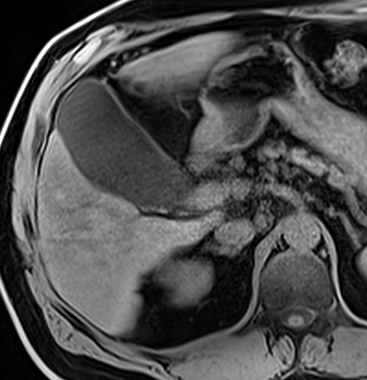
MRI abdomen, liver protocol with extracellular contrast, eight matched axial images.
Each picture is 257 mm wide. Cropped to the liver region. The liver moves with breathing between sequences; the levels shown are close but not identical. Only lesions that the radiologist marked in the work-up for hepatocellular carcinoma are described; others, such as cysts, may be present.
Image 1 of 8: Fat-suppressed T1 before contrast. A lesion of 2.1 cm in segment VI is about isointense to the liver on pre-contrast T1.
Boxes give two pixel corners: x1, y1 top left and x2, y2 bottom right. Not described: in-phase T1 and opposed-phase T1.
Position of the lesion: x1=74 y1=253 x2=94 y2=267.
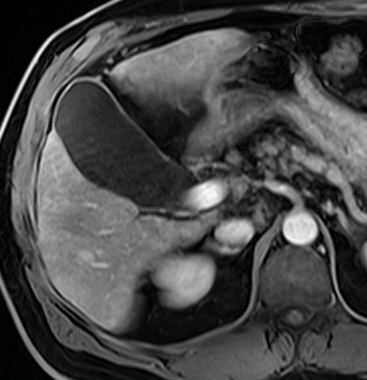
Image 2 of 8: Arterial phase T1 with fat suppression. The lesion shows arterial phase hyperenhancement. Position of the lesion: x1=79 y1=251 x2=93 y2=268.
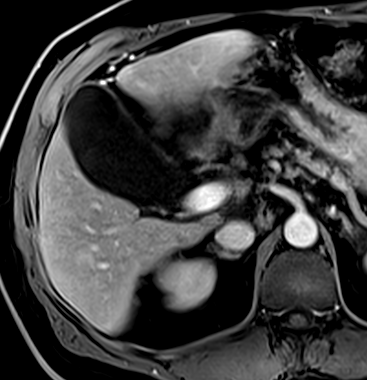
Image 3 of 8: T1 fat-sat after contrast, portal venous phase. The lesion does not wash out in the portal venous phase and has no enhancing capsule. Bounding box of the lesion: x1=77 y1=253 x2=94 y2=272.
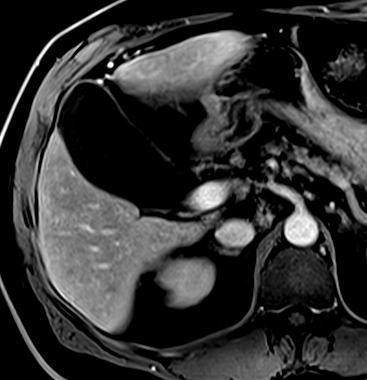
Image 4 of 8: T1 fat-sat after contrast, delayed phase. The lesion cannot be told from the liver in the delayed phase.
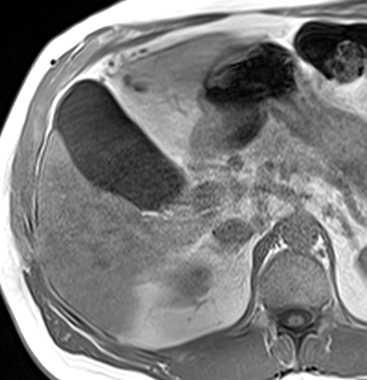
Image 5 of 8: T1 in-phase.
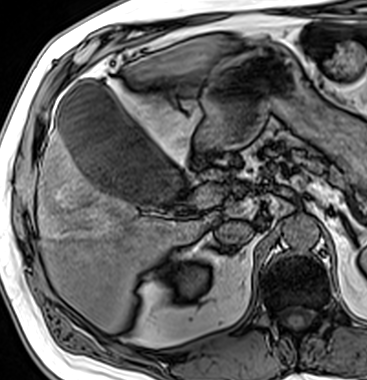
Image 6 of 8: Opposed-phase T1.
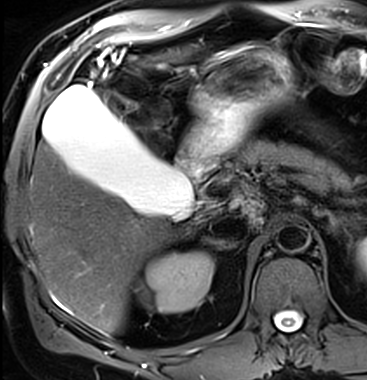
Image 7 of 8: Fat-suppressed T2. The lesion is not visible on T2.
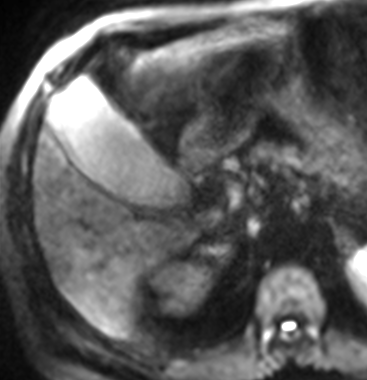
Image 8 of 8: DWI at high b-value, b800. The lesion cannot be told from the liver on high b-value diffusion.
LI-RADS category LR-3 (intermediate probability of malignancy). The major features alone would give LR-4; the radiologist chose one step lower. The radiologist's working diagnosis was a dysplastic nodule.